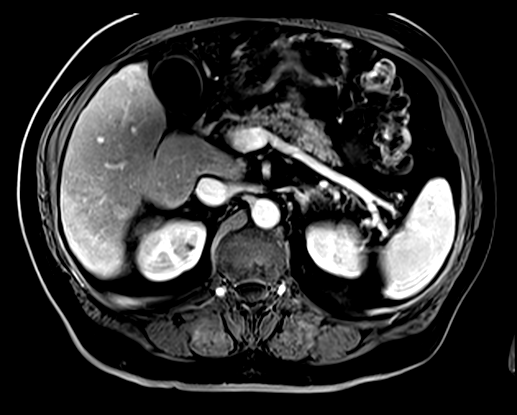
MRI of the liver, transverse image.
T1 fat-sat after contrast, portal venous phase.
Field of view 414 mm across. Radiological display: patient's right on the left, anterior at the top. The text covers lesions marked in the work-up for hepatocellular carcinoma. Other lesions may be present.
Description: This image shows a 12 mm nodule in segment VI. It has nearly the same signal as the liver in the portal venous phase and has no enhancing capsule. The radiologist also recorded washout in the portal venous phase, which is at most subtle on this image.
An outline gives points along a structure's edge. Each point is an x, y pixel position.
Outline of the nodule: (115, 205) (119, 205) (124, 210) (125, 214) (122, 216) (116, 215) (114, 209).
Conclusion: Reading of the full exam: LI-RADS LR-5. HCC by imaging criteria.